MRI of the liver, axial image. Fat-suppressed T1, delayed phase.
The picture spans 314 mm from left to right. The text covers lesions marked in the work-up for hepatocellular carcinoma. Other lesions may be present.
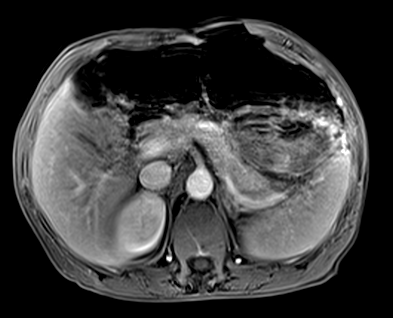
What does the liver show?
This patient had no HCC. Chronic liver disease without cirrhosis.